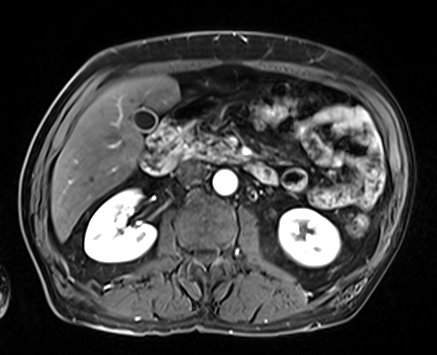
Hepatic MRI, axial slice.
Fat-suppressed T1, arterial phase.
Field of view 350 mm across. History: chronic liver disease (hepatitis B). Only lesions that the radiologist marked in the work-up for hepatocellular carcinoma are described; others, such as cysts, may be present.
Conclusion: This patient had no HCC.
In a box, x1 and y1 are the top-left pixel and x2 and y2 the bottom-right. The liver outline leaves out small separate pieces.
Bounding box of the liver: x1=52 y1=77 x2=177 y2=240.